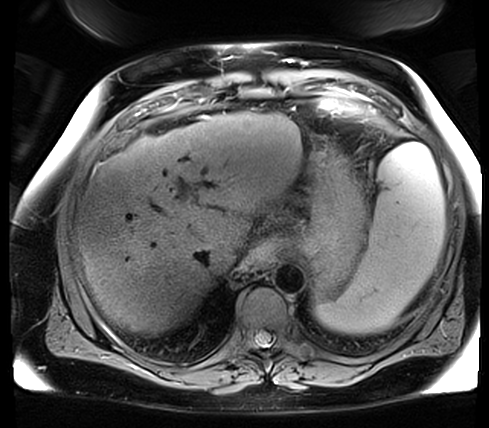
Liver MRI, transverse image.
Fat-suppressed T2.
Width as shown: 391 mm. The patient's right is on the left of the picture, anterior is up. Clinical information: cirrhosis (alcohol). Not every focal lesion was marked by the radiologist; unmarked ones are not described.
IMPRESSION: This patient had no HCC.